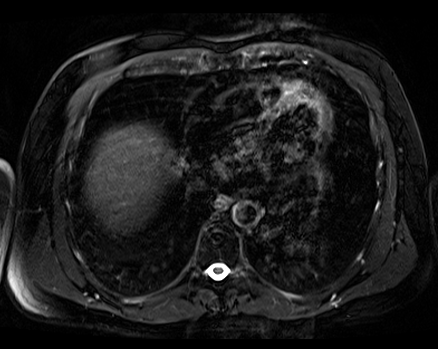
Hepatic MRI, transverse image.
T2 fat-sat.
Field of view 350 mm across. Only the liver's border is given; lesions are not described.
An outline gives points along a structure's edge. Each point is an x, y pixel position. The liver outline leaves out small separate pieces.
Liver outline: 134,125 151,126 162,131 164,134 169,163 164,181 155,199 146,212 128,225 120,225 102,212 93,196 90,187 91,169 100,145 107,134 122,126.